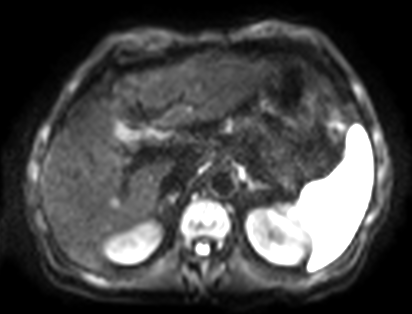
Liver MRI, transverse image.
DWI at high b-value (b = 800 s/mm²).
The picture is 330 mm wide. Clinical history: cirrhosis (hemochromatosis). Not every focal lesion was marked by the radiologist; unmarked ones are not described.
10 mm observation in segment VI. It is hyperintense on high b-value diffusion.
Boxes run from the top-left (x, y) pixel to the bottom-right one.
Bounding box of the observation: (110, 199) to (118, 207). On the whole exam it was read as LI-RADS category LR-4 (probably HCC). The radiologist's working diagnosis was a dysplastic nodule.